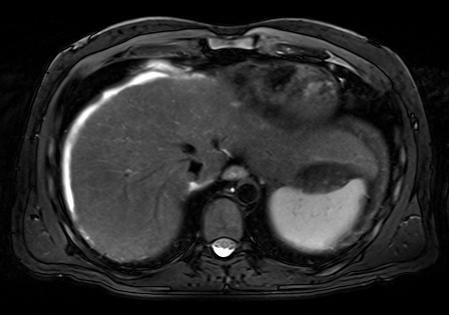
Hepatic MRI, axial slice.
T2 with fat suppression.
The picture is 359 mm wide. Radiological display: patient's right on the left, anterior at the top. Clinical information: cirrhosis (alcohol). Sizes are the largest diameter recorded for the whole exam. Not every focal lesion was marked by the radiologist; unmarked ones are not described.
Summary: No HCC was found on this exam.